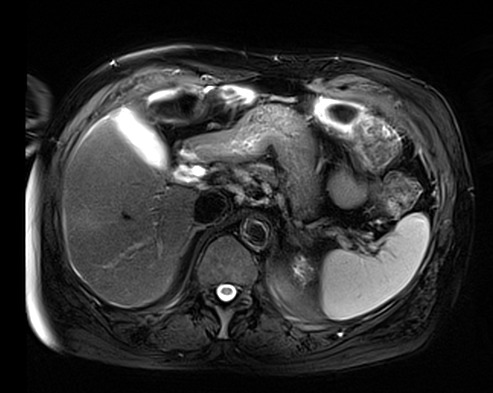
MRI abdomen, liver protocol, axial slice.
Fat-suppressed T2.
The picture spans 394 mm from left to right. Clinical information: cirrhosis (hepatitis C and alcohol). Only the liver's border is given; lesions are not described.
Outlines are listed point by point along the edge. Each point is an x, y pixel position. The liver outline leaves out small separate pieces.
Liver outline: 105,121 110,123 113,131 123,142 130,154 143,167 157,173 163,182 169,187 181,188 195,195 192,222 184,239 183,246 181,248 180,261 172,282 156,298 149,302 137,305 129,305 113,300 102,294 91,283 89,283 85,277 80,274 77,268 67,238 67,228 65,225 64,215 64,197 67,174 70,171 79,149 89,134 99,124 102,124.